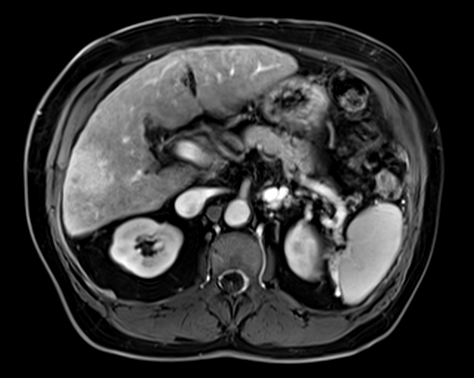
MRI abdomen, liver protocol, axial image.
Fat-suppressed T1, portal venous phase.
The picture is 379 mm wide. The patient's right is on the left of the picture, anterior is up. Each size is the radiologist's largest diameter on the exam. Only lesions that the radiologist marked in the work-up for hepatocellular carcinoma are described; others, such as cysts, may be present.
Description: This image shows an observation of 6.3 cm in segments V, VI, VII and VIII. It remains hyperintense to the liver in the portal venous phase without washout and shows no capsule. This slice passes off its center.
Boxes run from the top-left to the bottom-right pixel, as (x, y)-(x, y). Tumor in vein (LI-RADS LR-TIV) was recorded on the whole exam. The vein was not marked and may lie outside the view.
The observation lies within (68, 145)-(110, 195).